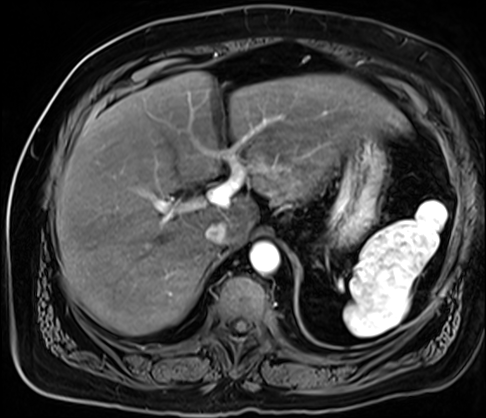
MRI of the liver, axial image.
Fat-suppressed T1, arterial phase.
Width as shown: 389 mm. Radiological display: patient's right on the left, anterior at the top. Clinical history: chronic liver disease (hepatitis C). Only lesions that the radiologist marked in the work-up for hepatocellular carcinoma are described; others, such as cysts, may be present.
No HCC was found on this exam.
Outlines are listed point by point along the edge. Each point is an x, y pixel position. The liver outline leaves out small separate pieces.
The liver's border passes through 193,72 200,72 207,76 214,87 215,116 224,144 220,152 221,169 219,173 205,183 190,199 201,204 210,204 226,209 237,197 246,198 253,202 256,217 244,237 236,243 226,242 226,226 220,220 211,223 205,229 204,235 217,248 217,250 202,269 186,301 173,320 164,326 151,330 130,331 118,328 94,312 85,299 76,290 65,266 59,231 65,177 71,161 85,134 105,112 114,105 148,89 153,85. Another part of it: 312,76 347,77 359,82 392,107 411,127 407,135 393,134 389,136 365,136 360,138 341,155 326,181 316,193 300,201 275,203 254,187 249,181 247,171 235,151 230,121 231,98 235,93 257,85.